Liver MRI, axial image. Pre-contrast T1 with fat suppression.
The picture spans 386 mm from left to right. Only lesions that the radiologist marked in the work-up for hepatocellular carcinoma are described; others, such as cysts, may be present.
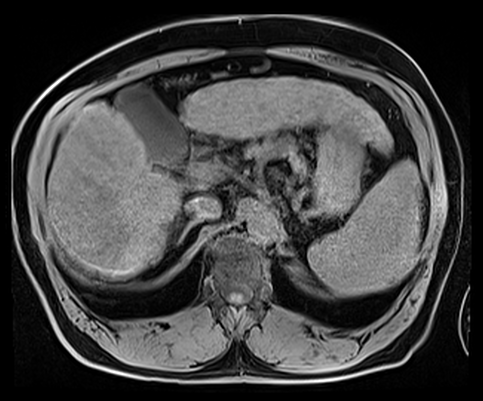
No hepatocellular carcinoma was diagnosed in this patient. Background: cirrhosis.